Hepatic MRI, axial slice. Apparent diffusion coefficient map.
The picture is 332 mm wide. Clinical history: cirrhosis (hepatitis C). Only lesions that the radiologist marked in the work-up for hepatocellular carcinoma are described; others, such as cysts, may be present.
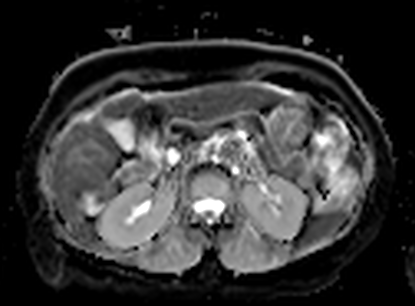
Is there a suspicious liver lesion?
There is a mass of 47 mm in segment 5. It is visible on the ADC map.
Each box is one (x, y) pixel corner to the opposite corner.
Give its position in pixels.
Position of the mass: (66, 141) to (114, 180).
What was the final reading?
With all sequences, the radiologist's category is LR-5 (definitely HCC). Biopsy: well differentiated hepatocellular carcinoma.